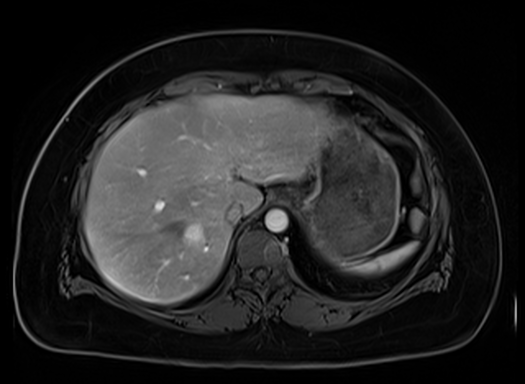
Hepatic MRI, axial slice.
T1 fat-sat after contrast, arterial phase.
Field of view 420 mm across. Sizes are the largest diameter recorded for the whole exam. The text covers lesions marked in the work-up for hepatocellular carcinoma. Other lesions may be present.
Reading: 21 mm segment 7 lesion. It is hyperenhancing in the arterial phase.
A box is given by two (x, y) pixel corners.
Bounding box of the lesion: (184, 223)-(202, 245).
Summary: On the whole exam it was read as LI-RADS LR-5. Tissue diagnosis: well differentiated HCC.